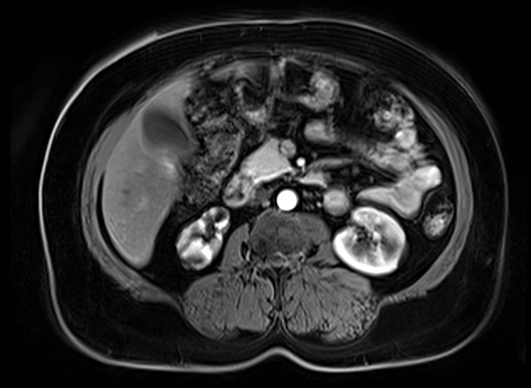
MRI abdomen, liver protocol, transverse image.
Fat-suppressed T1, arterial phase.
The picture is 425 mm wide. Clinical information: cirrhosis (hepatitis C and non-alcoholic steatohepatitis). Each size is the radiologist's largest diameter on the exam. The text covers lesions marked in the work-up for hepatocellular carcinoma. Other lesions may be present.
- Findings: An 18 mm observation in segment V is seen. It is hyperenhancing in the arterial phase. This slice passes off its center.
- Impression: On the whole exam it was read as LR-5, definitely HCC. Diagnosed as hepatocellular carcinoma on imaging.